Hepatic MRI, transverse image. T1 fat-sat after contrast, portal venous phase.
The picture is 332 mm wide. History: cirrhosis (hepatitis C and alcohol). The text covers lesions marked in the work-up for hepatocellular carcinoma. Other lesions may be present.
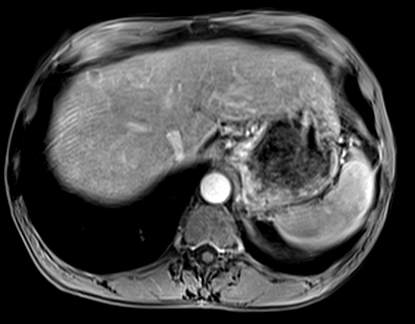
{"findings": "There is a 17 mm segment 8 nodule. It shows washout in the portal venous phase and has an enhancing capsule.",
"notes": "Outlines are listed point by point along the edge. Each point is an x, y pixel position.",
"position": "Outline of the nodule: (89, 71) (98, 71) (100, 73) (100, 84) (92, 86) (89, 83) (87, 80) (87, 73).", "impression": "On the whole exam it was read as LR-5 (definitely HCC). HCC by imaging criteria."}